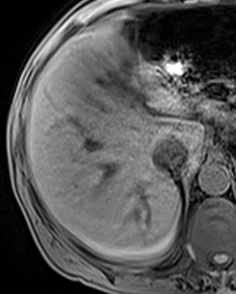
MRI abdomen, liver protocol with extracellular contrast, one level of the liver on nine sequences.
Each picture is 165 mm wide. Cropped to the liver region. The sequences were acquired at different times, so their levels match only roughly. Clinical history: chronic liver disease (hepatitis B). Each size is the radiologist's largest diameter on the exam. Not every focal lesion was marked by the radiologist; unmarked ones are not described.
Image 1: Unenhanced T1 fat-sat.
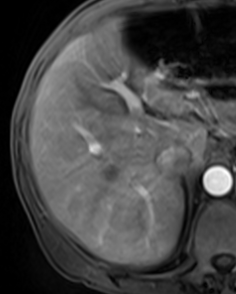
Image 2: Early after contrast, first of three in one breath-hold.
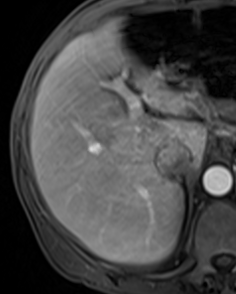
Image 3: Second of three early post-contrast acquisitions.
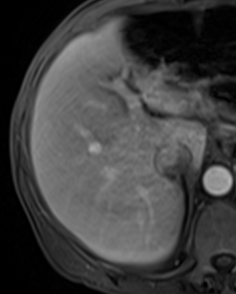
Image 4: Early after contrast, third of three in one breath-hold.
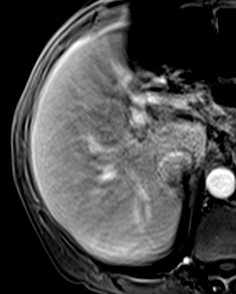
Image 5: Fat-suppressed T1, portal venous phase.
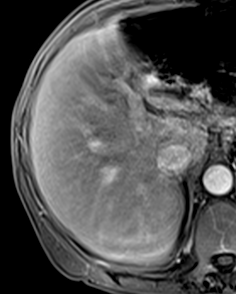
Image 6: Fat-suppressed T1, delayed phase.
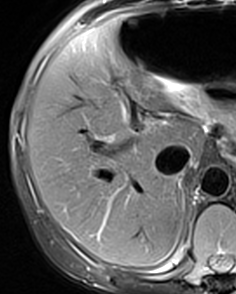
Image 7: T2 with fat suppression.
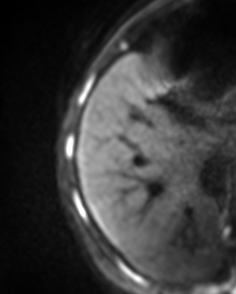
Image 8: DWI at high b-value, b800.
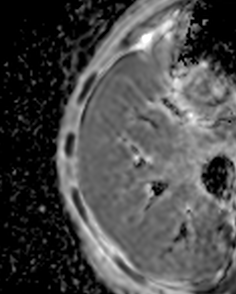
Image 9: Apparent diffusion coefficient map.
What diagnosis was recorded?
No HCC was found on this exam.